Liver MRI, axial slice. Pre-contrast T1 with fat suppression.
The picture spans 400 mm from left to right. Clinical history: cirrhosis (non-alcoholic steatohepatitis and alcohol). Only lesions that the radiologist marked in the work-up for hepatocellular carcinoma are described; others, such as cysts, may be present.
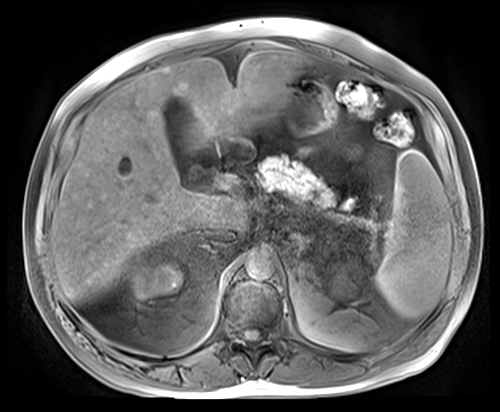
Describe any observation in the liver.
42 mm mass in segment 3. It is about isointense to the liver on pre-contrast T1. This slice passes off its center.
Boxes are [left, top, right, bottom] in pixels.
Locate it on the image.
Position of the mass: [252, 66, 290, 98].
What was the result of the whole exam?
With all sequences, the radiologist's category is LR-5 (definitely HCC). Diagnosed as hepatocellular carcinoma on imaging.